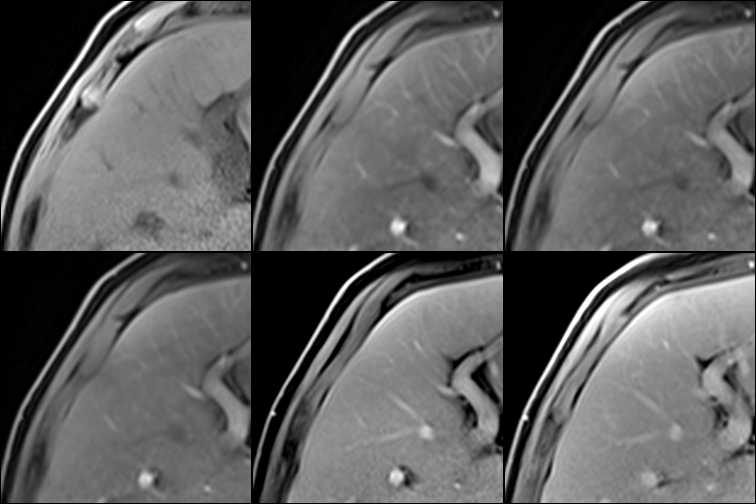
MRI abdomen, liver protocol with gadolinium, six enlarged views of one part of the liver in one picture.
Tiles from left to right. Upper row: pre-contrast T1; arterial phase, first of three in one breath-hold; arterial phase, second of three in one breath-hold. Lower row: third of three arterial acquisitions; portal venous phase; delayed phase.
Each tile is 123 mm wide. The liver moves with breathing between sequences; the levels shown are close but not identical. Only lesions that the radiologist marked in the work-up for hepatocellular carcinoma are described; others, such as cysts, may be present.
No HCC was found on this exam. The liver is cirrhotic.